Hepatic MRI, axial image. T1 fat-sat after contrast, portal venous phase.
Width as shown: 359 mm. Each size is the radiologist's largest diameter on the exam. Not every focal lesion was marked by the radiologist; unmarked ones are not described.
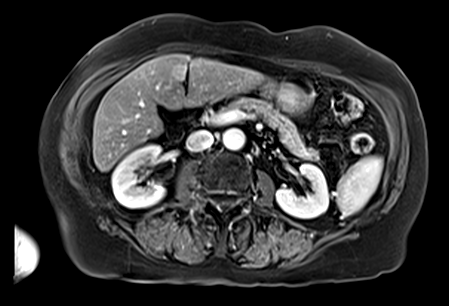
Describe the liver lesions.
This image shows a nodule of 1.4 cm in segment IV. It is brighter than the liver in the portal venous phase and is bordered by an enhancing capsule. The radiologist also recorded washout in the portal venous phase, which is hard to see on this image.
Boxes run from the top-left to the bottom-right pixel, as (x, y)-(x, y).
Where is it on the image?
Position of the nodule: (173, 65)-(186, 80).
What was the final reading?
Reading of the full exam: LI-RADS category LR-5 (definitely HCC). Biopsy: well differentiated hepatocellular carcinoma.